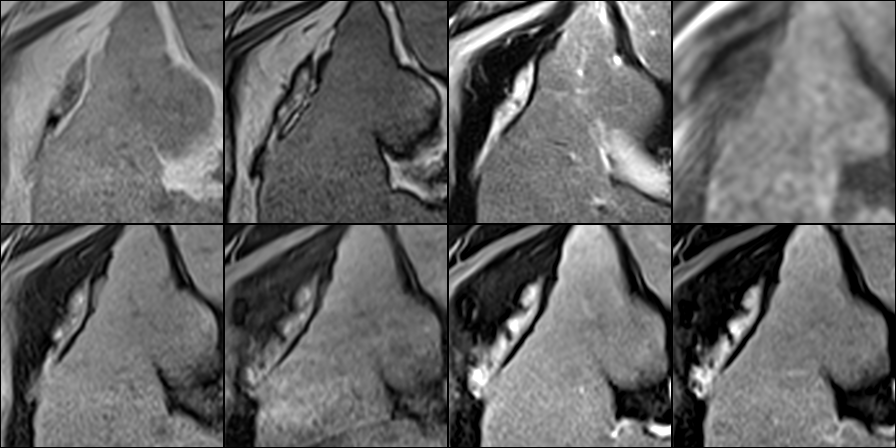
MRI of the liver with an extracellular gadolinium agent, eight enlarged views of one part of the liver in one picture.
Tiles from left to right. Upper row: in-phase T1; opposed-phase T1; fat-suppressed T2; high-b DWI. Lower row: pre-contrast T1; arterial phase; portal venous phase; delayed phase.
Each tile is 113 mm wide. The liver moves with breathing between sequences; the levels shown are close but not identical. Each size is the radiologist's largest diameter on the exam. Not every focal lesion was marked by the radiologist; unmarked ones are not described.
Summary: This patient had no HCC. Known cirrhosis.